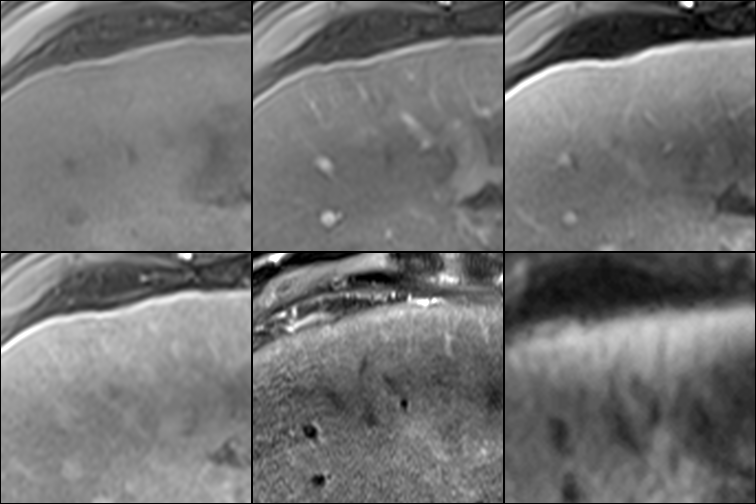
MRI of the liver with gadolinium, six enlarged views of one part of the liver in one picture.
Tiles from left to right. Upper row: pre-contrast T1; arterial phase; portal venous phase. Lower row: delayed phase; fat-suppressed T2; high-b DWI.
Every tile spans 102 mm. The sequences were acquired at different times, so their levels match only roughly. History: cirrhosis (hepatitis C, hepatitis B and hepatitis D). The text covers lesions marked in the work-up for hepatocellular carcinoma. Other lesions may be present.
FINDINGS: This image shows a 1.2 cm lesion in segment IV. It is about isointense to the liver in the arterial phase. It shows washout in the portal venous phase. It is darker than the liver in the delayed phase (washout). It is not visible on pre-contrast T1, on T2 or on high b-value diffusion. An enhancing capsule was recorded for this lesion. Arterial phase hyperenhancement was recorded for this lesion but is not obvious on these views.
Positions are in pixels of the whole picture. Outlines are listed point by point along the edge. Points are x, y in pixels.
On the delayed phase tile, the outline of the lesion runs through 113,381 124,389 124,399 120,403 113,403 105,395 106,385.
Impression: 1.2 cm lesion in segment IV. LI-RADS category LR-5 (definitely HCC). Diagnosed as hepatocellular carcinoma on imaging.